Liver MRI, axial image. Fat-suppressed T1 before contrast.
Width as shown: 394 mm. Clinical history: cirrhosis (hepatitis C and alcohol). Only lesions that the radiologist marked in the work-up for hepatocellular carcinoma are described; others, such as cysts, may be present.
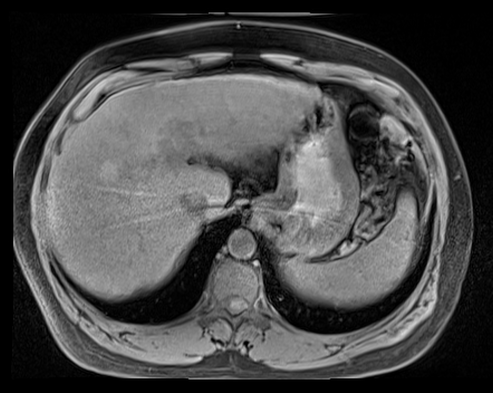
- Findings: Segment 8 nodule. It has nearly the same signal as the liver on pre-contrast T1.
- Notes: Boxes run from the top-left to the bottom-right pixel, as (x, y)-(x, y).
- Position: The nodule lies within (83, 159)-(119, 192).
- Impression: Reading of the full exam: LR-5, definitely HCC. HCC by imaging criteria.